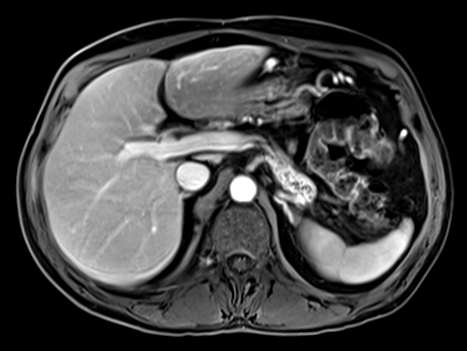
Liver MRI, axial image.
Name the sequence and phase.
Portal venous phase T1 with fat suppression.
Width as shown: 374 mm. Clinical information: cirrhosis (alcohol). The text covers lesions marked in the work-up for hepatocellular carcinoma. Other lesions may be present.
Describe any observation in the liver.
No hepatocellular carcinoma was diagnosed in this patient.